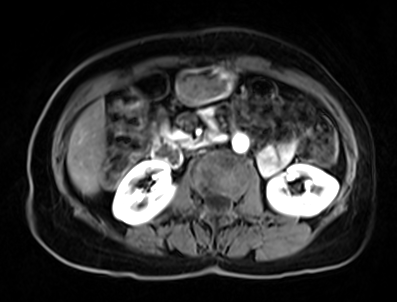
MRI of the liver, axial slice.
Fat-suppressed T1, arterial phase.
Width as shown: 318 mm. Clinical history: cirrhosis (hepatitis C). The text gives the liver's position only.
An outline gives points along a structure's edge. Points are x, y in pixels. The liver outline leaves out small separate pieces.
Liver outline: 101,99 103,100 105,154 99,168 97,187 93,192 87,194 73,178 69,162 70,144 75,126 79,119 85,111.